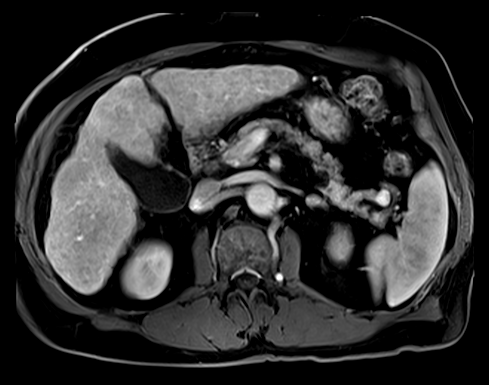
Hepatic MRI, axial image.
T1 fat-sat after contrast, portal venous phase.
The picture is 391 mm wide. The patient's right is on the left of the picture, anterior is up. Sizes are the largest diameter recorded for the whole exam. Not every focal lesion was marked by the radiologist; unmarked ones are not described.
FINDINGS: 45 mm mass in segment 4. It is about isointense to the liver in the portal venous phase. The radiologist also recorded washout in the portal venous phase, which is at most subtle on this image.
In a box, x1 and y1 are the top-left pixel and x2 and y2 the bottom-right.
Bounding box of the mass: x1=98 y1=102 x2=138 y2=137.